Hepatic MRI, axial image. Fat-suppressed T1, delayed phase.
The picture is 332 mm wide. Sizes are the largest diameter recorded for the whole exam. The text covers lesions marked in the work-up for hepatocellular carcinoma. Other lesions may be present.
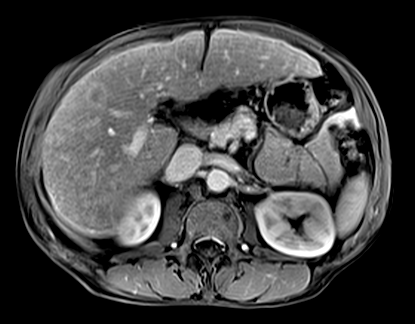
This image shows a 22 mm lesion in segment 5. It shows subtle washout in the delayed phase and has an enhancing capsule.
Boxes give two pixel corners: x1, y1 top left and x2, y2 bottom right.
Bounding box of the lesion: x1=89 y1=84 x2=105 y2=108.